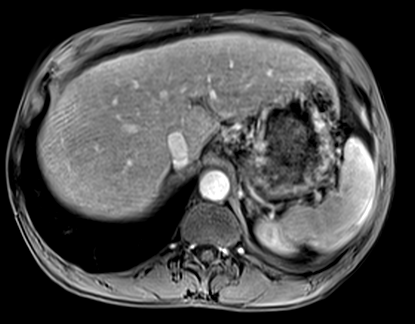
MRI of the liver, axial slice.
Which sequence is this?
Fat-suppressed T1, portal venous phase.
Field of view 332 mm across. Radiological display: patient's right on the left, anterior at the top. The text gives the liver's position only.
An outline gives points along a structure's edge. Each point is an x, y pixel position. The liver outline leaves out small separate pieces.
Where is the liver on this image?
The outline of the liver runs through 218,37 250,37 291,48 313,59 325,74 325,80 307,80 261,104 258,104 248,110 241,111 233,116 226,116 221,113 221,111 214,106 209,95 206,93 190,95 189,105 192,108 201,109 208,115 215,124 215,128 201,146 196,156 190,150 188,135 182,129 171,129 165,133 163,139 165,142 165,150 168,154 168,164 158,186 150,197 150,200 138,208 123,214 87,212 74,208 70,205 53,187 43,168 43,162 40,154 41,137 46,124 68,87 79,78 110,63 129,59 151,51 163,50 181,44 194,43.